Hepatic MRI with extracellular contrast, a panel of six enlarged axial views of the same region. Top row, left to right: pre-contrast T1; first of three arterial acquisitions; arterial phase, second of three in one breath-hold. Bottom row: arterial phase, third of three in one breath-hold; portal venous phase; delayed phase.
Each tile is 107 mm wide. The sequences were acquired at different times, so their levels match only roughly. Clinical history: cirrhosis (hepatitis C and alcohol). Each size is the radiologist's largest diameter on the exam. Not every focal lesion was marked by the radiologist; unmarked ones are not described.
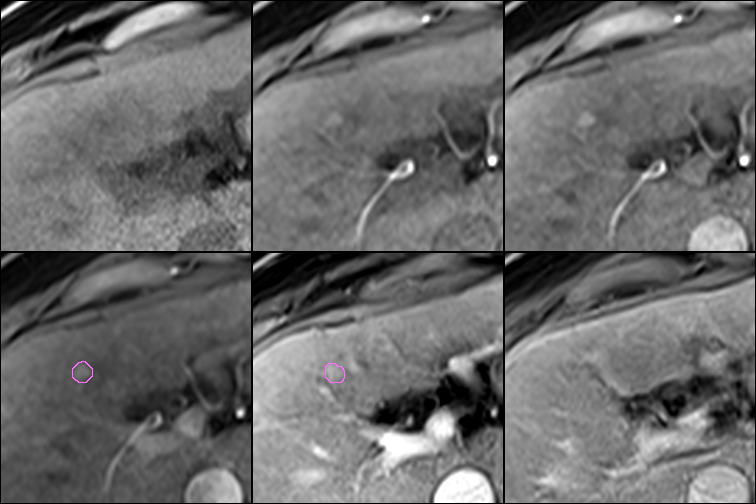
- Findings: This image shows a lesion of 9 mm in segment VIII. It is hyperenhancing in the arterial phase. It does not wash out in the portal venous phase and has no enhancing capsule. It cannot be told from the liver on pre-contrast T1 or in the delayed phase.
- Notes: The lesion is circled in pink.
- Impression: 9 mm lesion in segment VIII. Major features: arterial phase hyperenhancement. LR-4 (probably HCC). The major features alone give LR-3; ancillary features allow a step up to LR-4. The radiologist's working diagnosis was a dysplastic nodule.